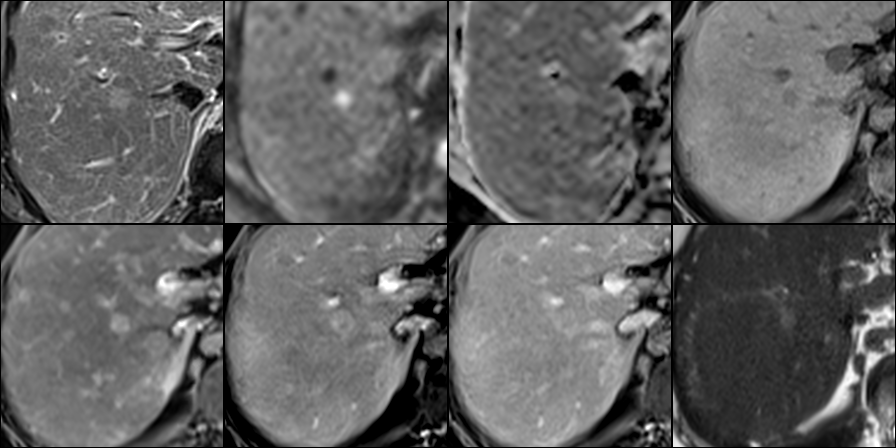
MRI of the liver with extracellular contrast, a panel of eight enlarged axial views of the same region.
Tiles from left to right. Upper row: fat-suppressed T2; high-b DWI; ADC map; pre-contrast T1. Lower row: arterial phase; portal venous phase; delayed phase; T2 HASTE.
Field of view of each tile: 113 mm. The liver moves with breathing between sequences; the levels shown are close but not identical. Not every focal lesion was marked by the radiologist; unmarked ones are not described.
This image shows a 16 mm nodule in segment VIII. It has high signal on T2. It is brighter than the liver on high b-value diffusion. It has a higher ADC than the liver. It is hypointense on pre-contrast T1. It is hyperenhancing in the arterial phase. It does not wash out in the portal venous phase. It does not wash out in the delayed phase and has an enhancing capsule. It is bright on both diffusion and the ADC map, so it does not restrict diffusion.
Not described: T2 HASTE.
Major features: arterial phase hyperenhancement and an enhancing capsule. Recorded diagnosis: HCC.